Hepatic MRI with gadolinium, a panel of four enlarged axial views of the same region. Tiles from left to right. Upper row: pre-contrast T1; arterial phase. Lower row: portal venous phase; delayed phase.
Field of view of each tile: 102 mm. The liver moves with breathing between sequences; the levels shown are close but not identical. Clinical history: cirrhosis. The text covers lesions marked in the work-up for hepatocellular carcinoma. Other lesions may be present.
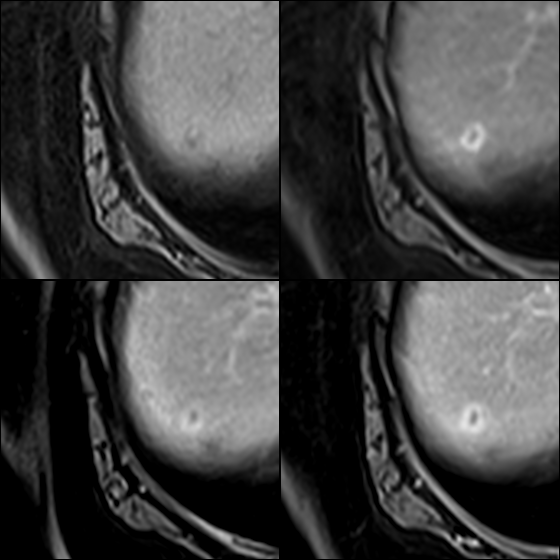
Reading: A 12 mm segment VII observation is seen. It is hypointense on pre-contrast T1. It enhances more than the liver in the arterial phase. It does not wash out in the portal venous phase and is bordered by an enhancing capsule. It stays brighter than the liver in the delayed phase (no washout).
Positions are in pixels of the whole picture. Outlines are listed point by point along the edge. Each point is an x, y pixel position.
Outline of the observation on the portal venous phase tile: 188,405 195,405 202,412 198,430 188,430 184,426 184,412. On the pre-contrast T1 tile, the outline of the observation runs through 191,124 198,124 202,131 202,142 192,151 187,147 187,128.
Conclusion: Observation of 12 mm in segment VII. Major features: arterial phase hyperenhancement and an enhancing capsule. LI-RADS category LR-4 (probably HCC). The radiologist's working diagnosis was a dysplastic nodule.